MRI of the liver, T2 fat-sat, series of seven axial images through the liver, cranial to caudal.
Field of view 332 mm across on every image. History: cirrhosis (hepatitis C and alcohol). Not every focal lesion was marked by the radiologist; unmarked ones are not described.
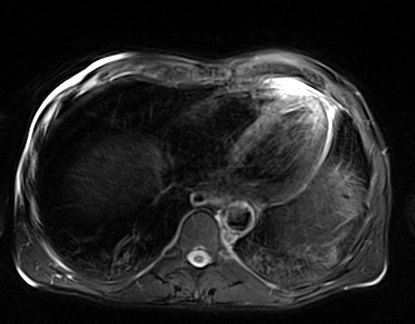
(1/7)
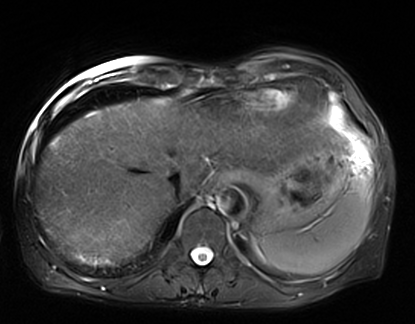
(2/7)
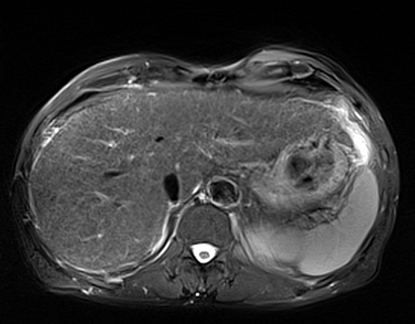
(3/7)
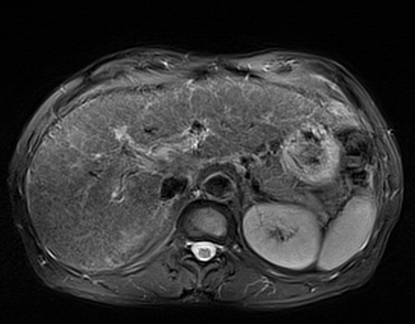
(4/7) A 22 mm observation in segment 5 is slightly brighter than the liver on T2.
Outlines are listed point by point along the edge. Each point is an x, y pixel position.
Outline of the 22 mm observation in segment 5: 74,127 84,133 82,137 82,144 85,148 82,151 78,151 73,146 71,146 67,140 65,140 68,132.
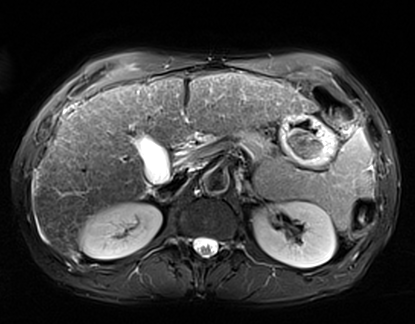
(5/7)
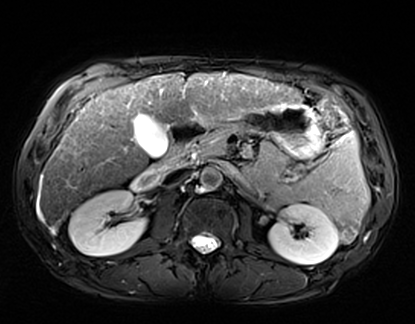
(6/7)
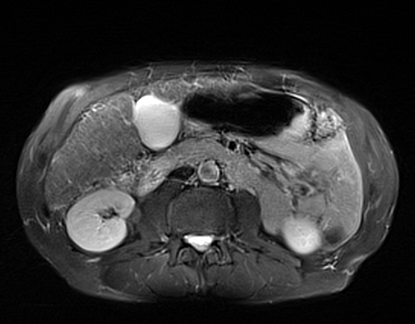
(7/7)
- Findings: The observation of 11 mm in segment 5 has no correlate on T2. The observation of 17 mm in segment 8 cannot be told from the liver on T2.
- Impression: Three lesions marked on this exam: observation of 11 mm in segment 5, LR-5, HCC by imaging; observation of 17 mm in segment 8, LR-5, HCC by imaging; 22 mm segment 5 observation, LR-5, biopsy-proven HCC. Recorded pattern: multiple tumors; Barcelona criteria: early stage. The radiologist recorded mild cirrhotic distortion.